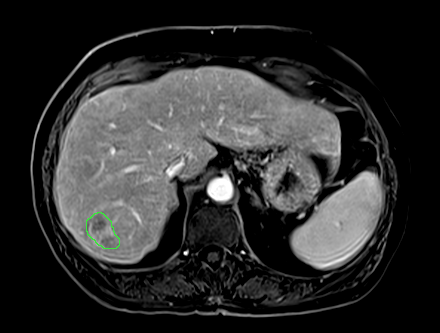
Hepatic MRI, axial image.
Portal venous phase T1 with fat suppression.
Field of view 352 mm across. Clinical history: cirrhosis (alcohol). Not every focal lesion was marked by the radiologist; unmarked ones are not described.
Findings: 30 mm segment VII mass. It washes out in the portal venous phase. An enhancing capsule in the portal venous phase was recorded for this lesion.
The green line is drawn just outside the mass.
Impression: Reading of the full exam: LR-5 (definitely HCC). HCC by imaging criteria.